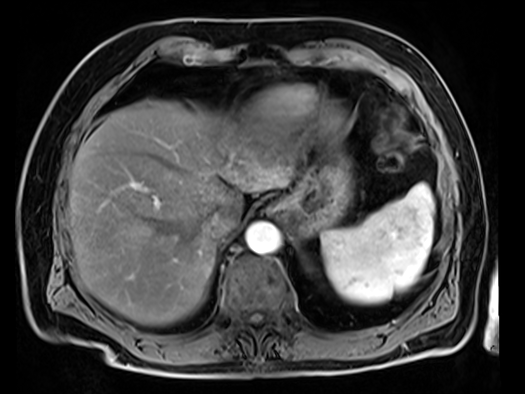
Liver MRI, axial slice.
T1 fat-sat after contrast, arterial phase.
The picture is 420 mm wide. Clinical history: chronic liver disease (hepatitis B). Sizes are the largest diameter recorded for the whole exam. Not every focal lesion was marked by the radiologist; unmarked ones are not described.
Conclusion: No HCC was found on this exam.